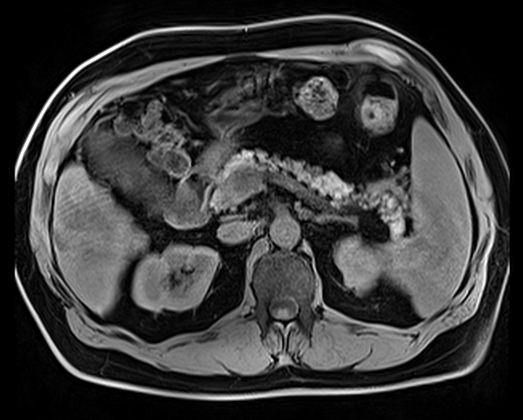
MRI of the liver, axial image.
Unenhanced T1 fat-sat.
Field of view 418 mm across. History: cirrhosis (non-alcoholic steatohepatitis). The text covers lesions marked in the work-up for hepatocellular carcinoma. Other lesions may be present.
Reading: There is an 18 mm segment V lesion. It is visible on pre-contrast T1. It is cut away from its widest part here.
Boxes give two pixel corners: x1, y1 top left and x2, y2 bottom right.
Bounding box of the lesion: x1=69 y1=188 x2=84 y2=201.
IMPRESSION: With all sequences, the radiologist's category is LI-RADS category LR-4 (probably HCC). Recorded as a presumed dysplastic nodule; not diagnosed as HCC.